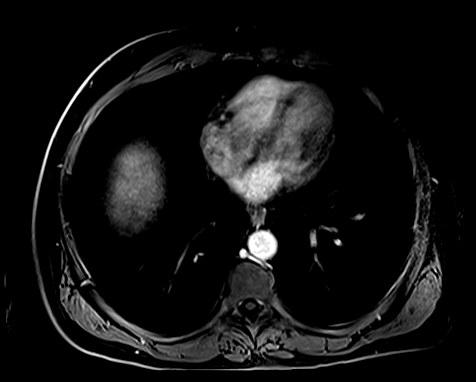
MRI abdomen, liver protocol, T1 fat-sat after contrast, portal venous phase, seven axial slices through the liver from superior to inferior.
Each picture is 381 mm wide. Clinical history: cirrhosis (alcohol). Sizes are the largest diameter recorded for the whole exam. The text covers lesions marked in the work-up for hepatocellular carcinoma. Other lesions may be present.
Image 1 of 7
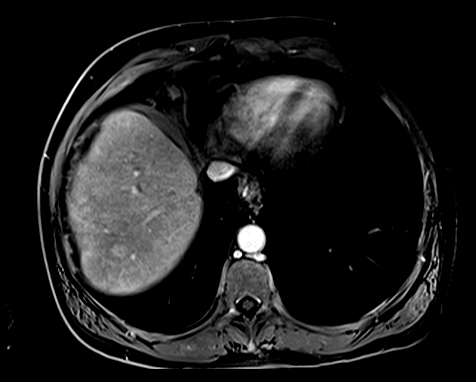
Image 2 of 7: A lesion of 1.3 cm in segment 7 remains hyperintense to the liver in the portal venous phase without washout and shows no capsule.
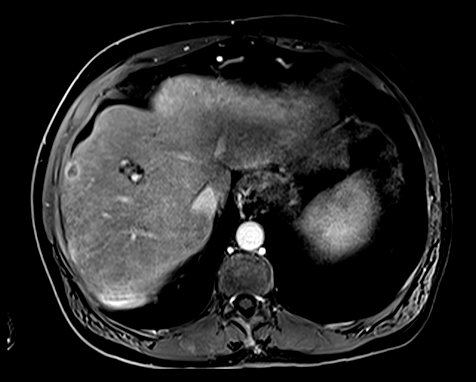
Image 3 of 7: A 1.5 cm segment 8 lesion shows washout in the portal venous phase and has an enhancing capsule.
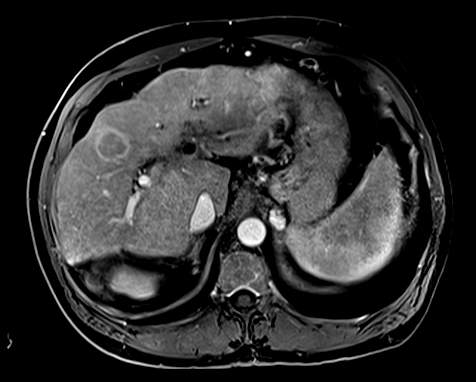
Image 4 of 7: A 2.8 cm segment 8 lesion is about isointense to the liver in the portal venous phase and has an enhancing capsule.
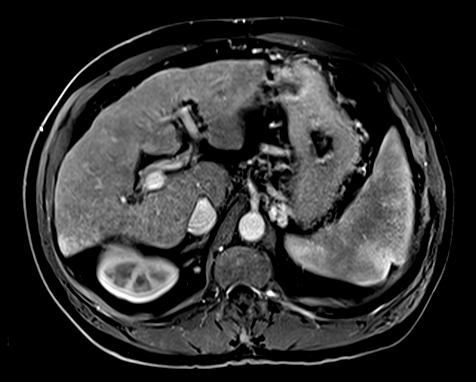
Image 5 of 7
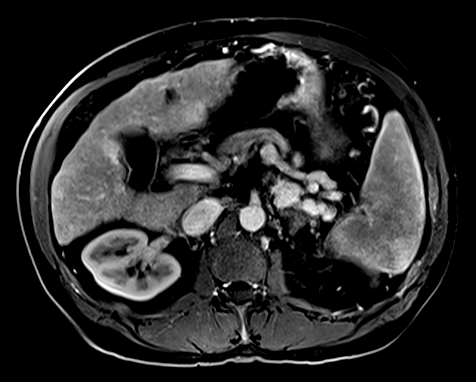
Image 6 of 7
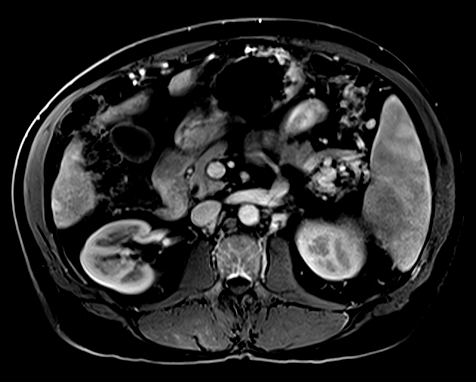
Image 7 of 7
IMPRESSION: Three lesions marked on this exam: lesion of 2.8 cm in segment 8, LR-5, HCC by imaging; lesion of 1.5 cm in segment 8, LR-5, HCC by imaging; 1.3 cm lesion in segment 7, LR-2, hemangioma. Recorded pattern: multiple tumors; Barcelona criteria: early stage. The radiologist recorded mild cirrhotic distortion and varices as a sign of portal hypertension.